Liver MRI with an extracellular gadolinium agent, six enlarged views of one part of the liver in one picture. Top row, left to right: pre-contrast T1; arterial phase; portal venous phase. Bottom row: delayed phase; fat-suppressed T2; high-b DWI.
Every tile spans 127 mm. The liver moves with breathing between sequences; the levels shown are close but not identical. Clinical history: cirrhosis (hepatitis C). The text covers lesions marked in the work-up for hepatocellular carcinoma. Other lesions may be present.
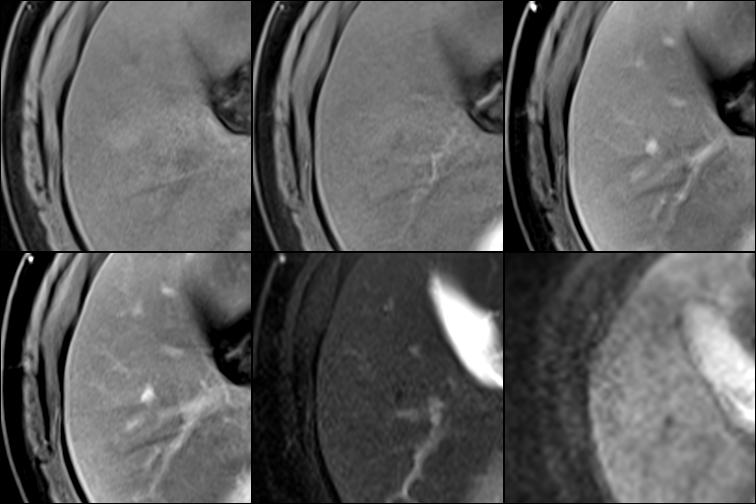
Reading: There is a 24 mm segment V lesion. It is mildly hyperintense on pre-contrast T1. It cannot be told from the liver in the arterial phase, in the portal venous phase, in the delayed phase, on T2 or on high b-value diffusion.
Conclusion: Lesion of 24 mm in segment V. LI-RADS LR-3. Recorded as a presumed dysplastic nodule; not diagnosed as HCC.